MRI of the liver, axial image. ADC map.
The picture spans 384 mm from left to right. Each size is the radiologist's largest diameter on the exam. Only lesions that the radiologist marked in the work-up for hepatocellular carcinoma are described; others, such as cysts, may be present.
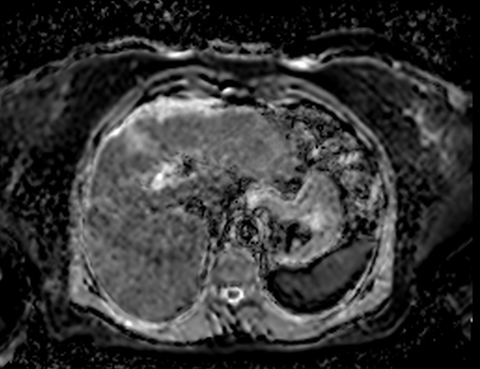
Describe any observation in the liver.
No hepatocellular carcinoma was diagnosed in this patient. The liver is cirrhotic.